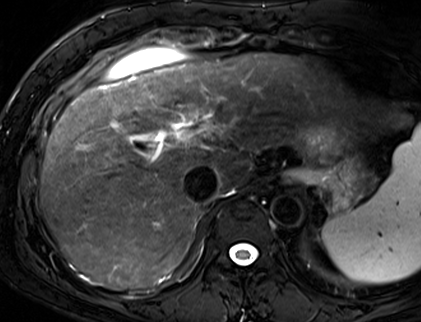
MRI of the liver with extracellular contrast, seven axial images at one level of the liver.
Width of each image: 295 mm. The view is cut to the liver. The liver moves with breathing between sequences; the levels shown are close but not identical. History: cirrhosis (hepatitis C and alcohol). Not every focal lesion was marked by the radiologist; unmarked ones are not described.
(1/7) T2 with fat suppression. A 9 mm lesion in segment VIII is slightly brighter than the liver on T2.
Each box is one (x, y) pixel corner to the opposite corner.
The lesion in segment VIII lies within (112, 105) to (121, 116).
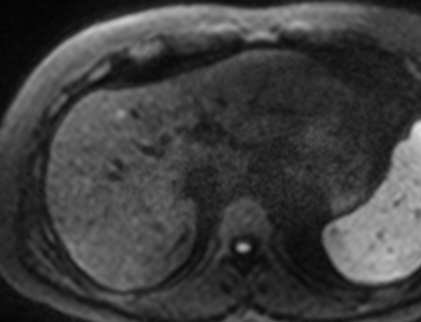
(2/7) Diffusion-weighted, high b-value (b = 800 s/mm²). The lesion in segment VIII is brighter than the liver on high b-value diffusion. The lesion in segment VIII lies within (115, 109) to (125, 118).
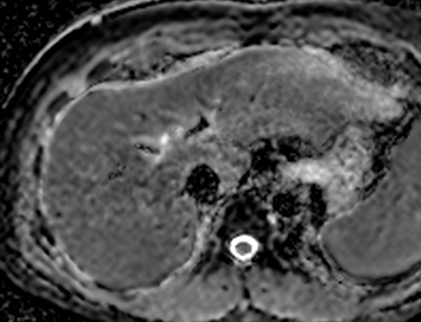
(3/7) ADC map. The lesion in segment VIII is not visible on the ADC map.
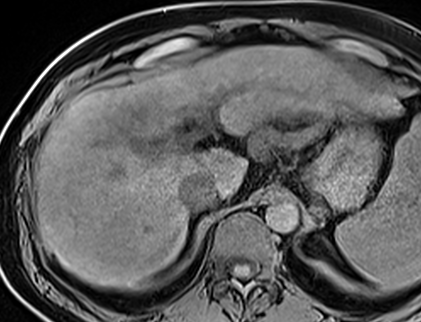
(4/7) Fat-suppressed T1 before contrast. The lesion in segment VIII is not visible on pre-contrast T1.
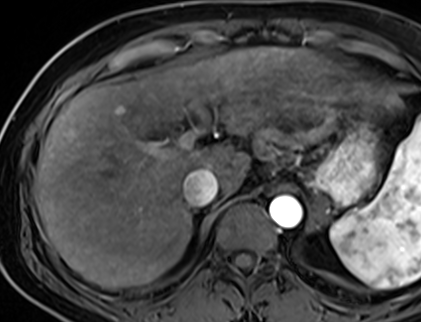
(5/7) Fat-suppressed T1, arterial phase. The lesion in segment VIII shows arterial phase hyperenhancement. Position of the lesion in segment VIII: (115, 105) to (125, 114).
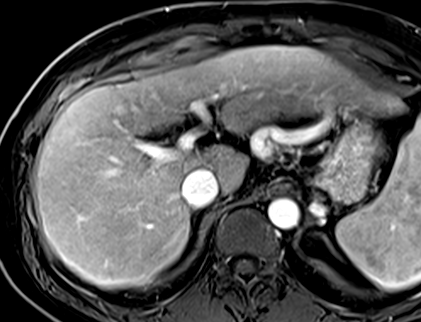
(6/7) Portal venous phase T1 with fat suppression. The lesion in segment VIII stays brighter than the liver in the portal venous phase (no washout) and shows no capsule. The lesion in segment VIII lies within (114, 105) to (125, 114).
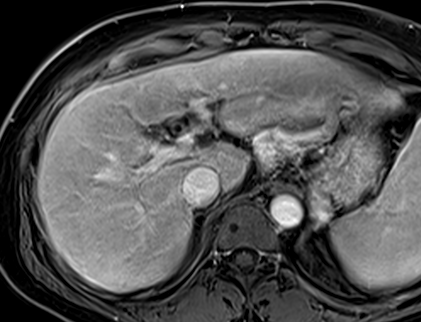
(7/7) Fat-suppressed T1, delayed phase. The lesion in segment VIII is not visible in the delayed phase.
IMPRESSION: 9 mm lesion in segment VIII. LR-4 (probably HCC). The major features alone give LR-3; ancillary features allow a step up to LR-4. Recorded as a presumed dysplastic nodule; not diagnosed as HCC. A further 37 mm lesion in segment II is also in view (LR-5, HCC by imaging).